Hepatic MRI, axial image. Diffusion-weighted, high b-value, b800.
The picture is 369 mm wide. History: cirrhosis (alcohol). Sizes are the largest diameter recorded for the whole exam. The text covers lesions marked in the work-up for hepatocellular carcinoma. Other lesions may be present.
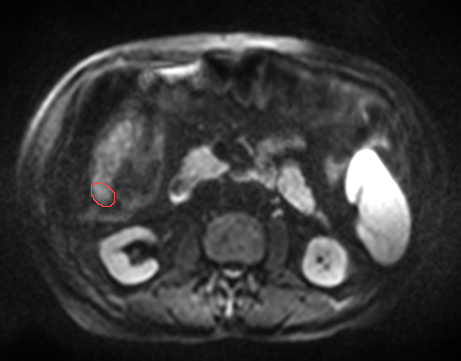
{"findings": "There is a 2.3 cm segment 6 lesion. It is hyperintense on high b-value diffusion.",
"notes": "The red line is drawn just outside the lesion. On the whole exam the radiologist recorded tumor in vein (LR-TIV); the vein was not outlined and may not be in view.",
"impression": "Recorded diagnosis: HCC."}